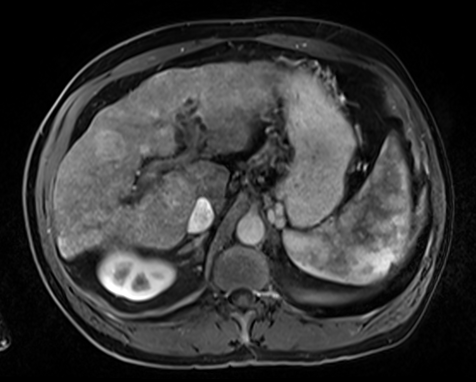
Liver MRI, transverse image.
Fat-suppressed T1, arterial phase.
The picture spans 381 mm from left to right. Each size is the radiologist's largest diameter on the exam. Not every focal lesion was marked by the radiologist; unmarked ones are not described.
FINDINGS: This image shows a 28 mm lesion in segment 8. It is brighter than the liver in the arterial phase.
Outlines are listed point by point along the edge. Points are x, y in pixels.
The outline of the lesion runs through 106,131 118,133 120,135 125,147 124,153 121,157 104,158 98,152 96,148 98,135.
IMPRESSION: Reading of the full exam: LI-RADS LR-5. Diagnosed as hepatocellular carcinoma on imaging.